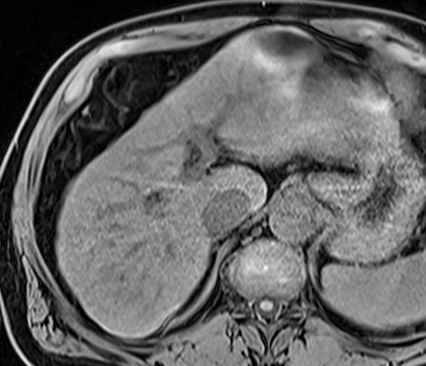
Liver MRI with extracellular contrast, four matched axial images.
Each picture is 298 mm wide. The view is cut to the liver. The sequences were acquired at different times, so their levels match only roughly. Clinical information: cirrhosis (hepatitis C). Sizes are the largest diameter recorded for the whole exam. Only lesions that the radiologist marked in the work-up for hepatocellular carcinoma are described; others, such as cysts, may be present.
Image 1: Fat-suppressed T1 before contrast. The 21 mm lesion in segment VI has no correlate on pre-contrast T1.
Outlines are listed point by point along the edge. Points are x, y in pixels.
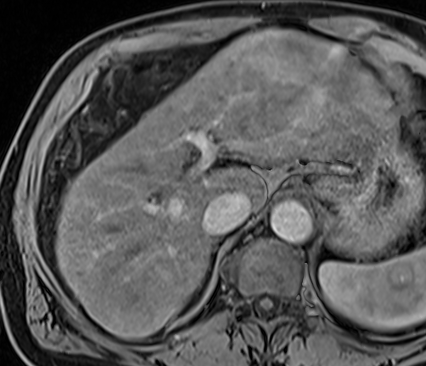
Image 2: Fat-suppressed T1, arterial phase. The lesion is hyperenhancing in the arterial phase. The outline of the lesion runs through (177, 191) (186, 192) (192, 200) (190, 214) (185, 219) (177, 218) (170, 211) (171, 197).
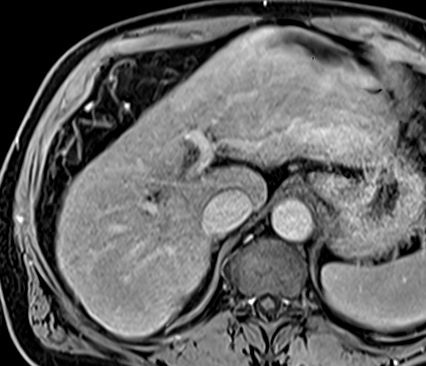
Image 3: Fat-suppressed T1, portal venous phase. The lesion is about isointense to the liver in the portal venous phase. The outline of the lesion runs through (175, 192) (182, 192) (189, 198) (191, 212) (187, 217) (180, 219) (171, 218) (164, 209) (164, 200) (170, 194).
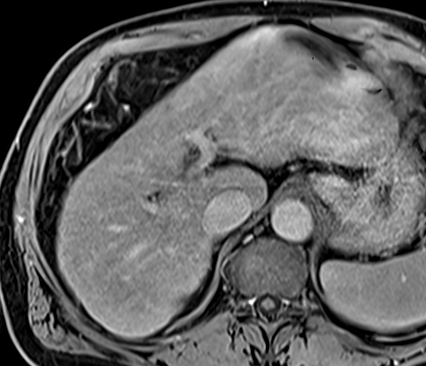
Image 4: T1 fat-sat after contrast, delayed phase. The lesion has nearly the same signal as the liver in the delayed phase and has an enhancing capsule. Outline of the lesion: (180, 190) (183, 190) (188, 194) (192, 201) (191, 211) (184, 218) (177, 218) (172, 213) (169, 205) (170, 196) (177, 194).
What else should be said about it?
Washout was recorded for this lesion and is subtle at most on these images.
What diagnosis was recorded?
21 mm lesion in segment VI. Major LI-RADS features recorded: arterial phase hyperenhancement, washout and an enhancing capsule. LI-RADS category LR-5 (definitely HCC). Tissue diagnosis: well differentiated HCC.